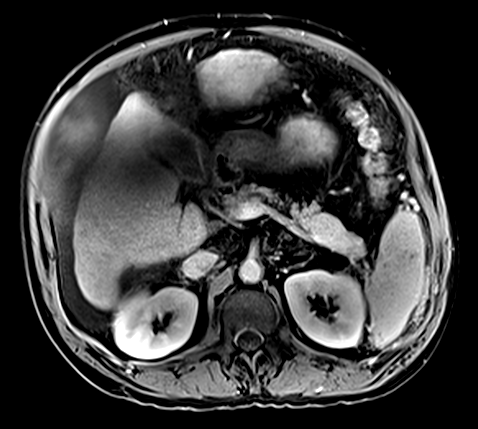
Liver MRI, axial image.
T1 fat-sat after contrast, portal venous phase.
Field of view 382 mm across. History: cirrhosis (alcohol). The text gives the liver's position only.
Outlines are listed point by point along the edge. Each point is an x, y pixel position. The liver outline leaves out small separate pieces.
The outline of the liver runs through 135,96 137,96 151,112 164,120 160,134 145,147 145,150 147,152 147,157 175,180 173,193 168,203 162,207 163,210 179,209 173,224 172,234 173,235 177,232 182,226 191,206 198,211 201,217 201,221 204,225 204,234 199,242 179,254 156,257 154,259 136,259 128,262 121,269 116,279 116,283 114,285 114,301 109,305 100,306 95,304 86,295 84,288 79,285 79,281 77,279 77,226 81,219 82,208 86,204 86,200 89,196 89,189 92,185 94,174 104,159 112,133. A separate part of the liver in this plane: 222,53 253,53 267,58 273,58 275,60 275,68 260,85 258,90 247,99 242,101 225,101 222,99 212,98 199,80 199,71 197,67 207,61 212,61.